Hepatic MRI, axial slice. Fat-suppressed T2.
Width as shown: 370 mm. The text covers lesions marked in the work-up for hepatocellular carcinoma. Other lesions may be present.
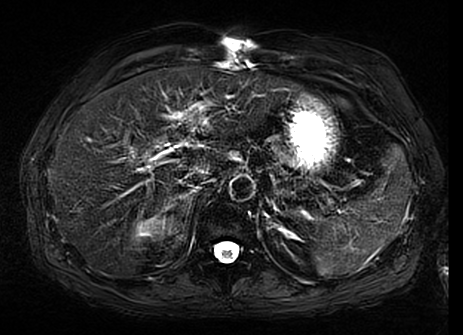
{"findings": "There is an observation in segments II and IV. It is slightly brighter than the liver on T2. This slice passes off its center.",
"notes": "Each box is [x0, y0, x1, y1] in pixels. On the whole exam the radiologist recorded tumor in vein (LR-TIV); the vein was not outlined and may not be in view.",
"position": "Position of the observation: [187, 117, 219, 151].", "impression": "Tissue diagnosis: well differentiated HCC."}